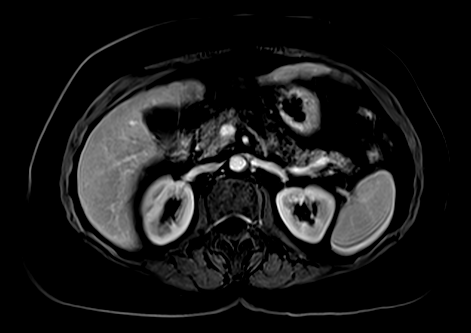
Hepatic MRI, transverse image.
Fat-suppressed T1, portal venous phase.
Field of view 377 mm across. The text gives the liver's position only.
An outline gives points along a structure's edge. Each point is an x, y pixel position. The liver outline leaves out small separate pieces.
The liver's border passes through 188,80 196,80 202,84 202,89 199,95 193,101 157,101 144,104 141,107 141,120 147,129 153,144 159,150 160,156 157,160 144,163 140,166 134,180 131,197 131,227 134,235 139,241 138,248 126,249 118,246 95,226 87,215 81,200 80,189 78,187 78,175 80,173 81,160 86,150 87,142 105,118 125,103 128,103 153,90. Another part of it: 290,65 319,65 332,71 329,73 316,74 314,76 291,77 276,83 261,83 261,77 272,75 280,68 285,68.